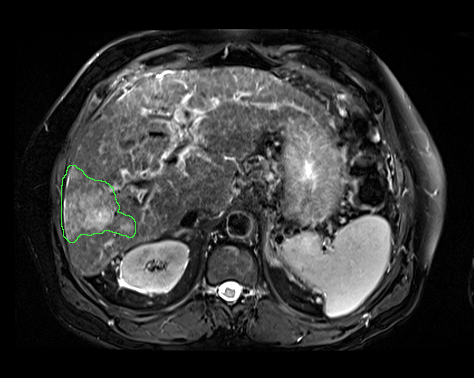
Liver MRI, axial image.
T2 with fat suppression.
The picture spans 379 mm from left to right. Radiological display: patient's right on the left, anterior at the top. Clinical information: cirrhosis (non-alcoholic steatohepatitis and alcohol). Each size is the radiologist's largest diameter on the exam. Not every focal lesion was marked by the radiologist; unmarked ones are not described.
A 63 mm observation in segments V, VI, VII and VIII is seen. It is brighter than the liver on T2.
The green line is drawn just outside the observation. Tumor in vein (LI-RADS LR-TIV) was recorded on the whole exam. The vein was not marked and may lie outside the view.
Tissue diagnosis: HCC.